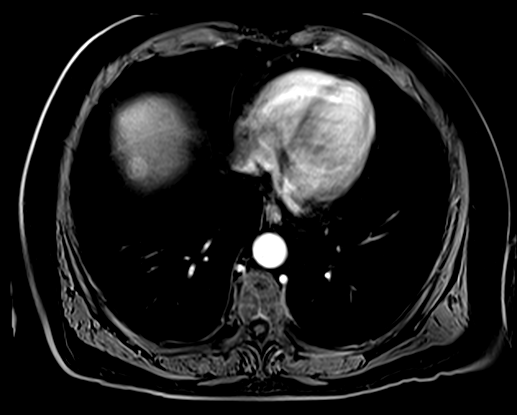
MRI of the liver, axial slice.
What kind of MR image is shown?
Fat-suppressed T1, portal venous phase.
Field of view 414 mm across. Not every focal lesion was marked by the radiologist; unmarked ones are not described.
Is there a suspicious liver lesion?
There is a lesion of 19 mm in segment VIII. It is brighter than the liver in the portal venous phase and shows no capsule. The radiologist also recorded washout in the portal venous phase, which is hard to see on this image.
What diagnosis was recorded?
On the whole exam it was read as LR-4 (probably HCC). The radiologist's working diagnosis was a dysplastic nodule.